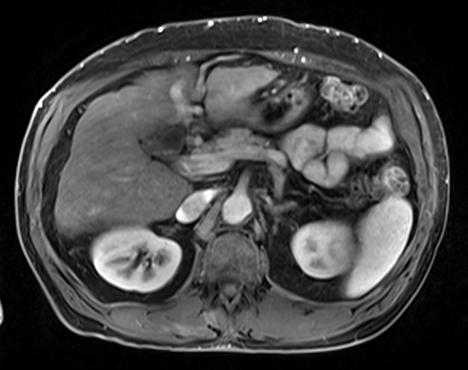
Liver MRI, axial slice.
Arterial phase T1 with fat suppression.
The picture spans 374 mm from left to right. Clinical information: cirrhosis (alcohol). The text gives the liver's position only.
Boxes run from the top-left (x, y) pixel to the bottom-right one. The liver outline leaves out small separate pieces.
The liver lies within (57, 67) to (195, 232). Another part of it: (207, 70) to (274, 116).